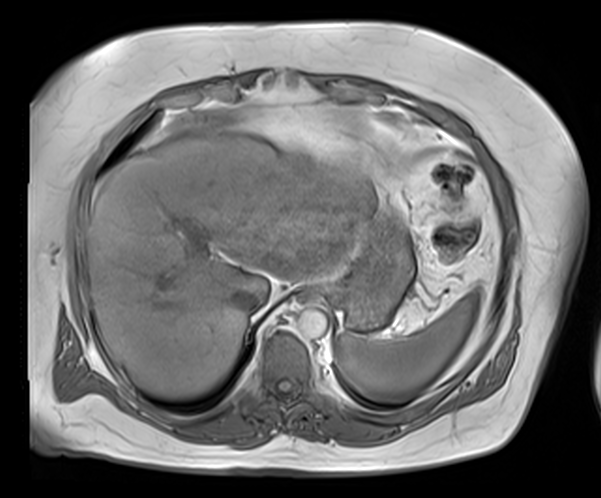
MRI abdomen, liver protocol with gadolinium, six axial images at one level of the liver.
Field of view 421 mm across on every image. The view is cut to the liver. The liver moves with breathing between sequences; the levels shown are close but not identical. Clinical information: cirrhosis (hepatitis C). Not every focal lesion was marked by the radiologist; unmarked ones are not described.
Image 1 of 6: Pre-contrast T1, fat suppression incomplete.
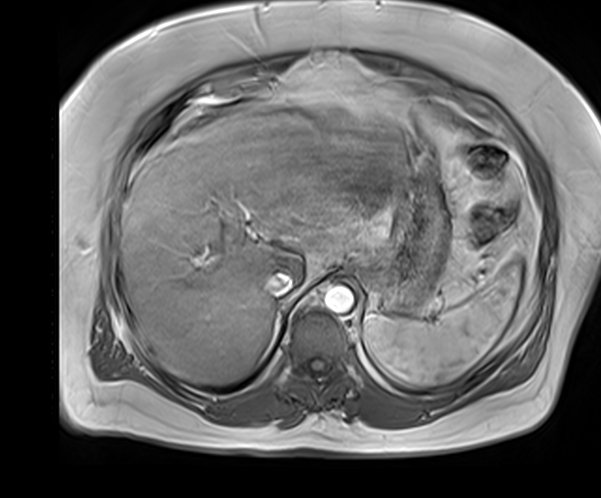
Image 2 of 6: Arterial phase T1, fat suppression incomplete.
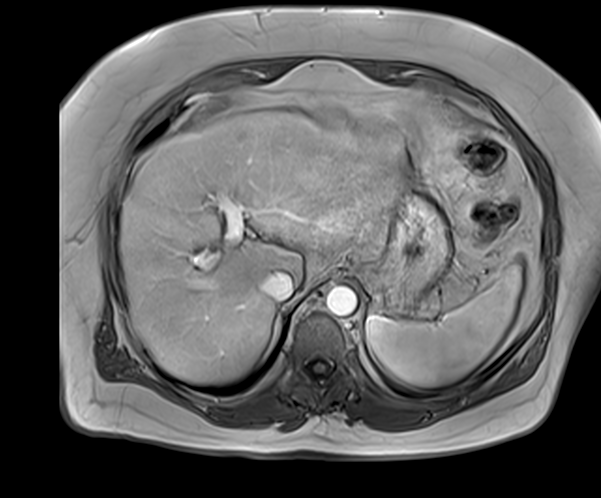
Image 3 of 6: Portal venous phase T1 with incomplete fat suppression.
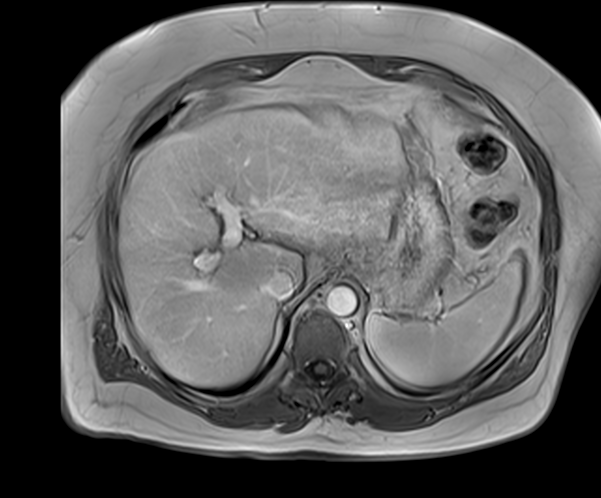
Image 4 of 6: Delayed phase T1, fat suppression incomplete.
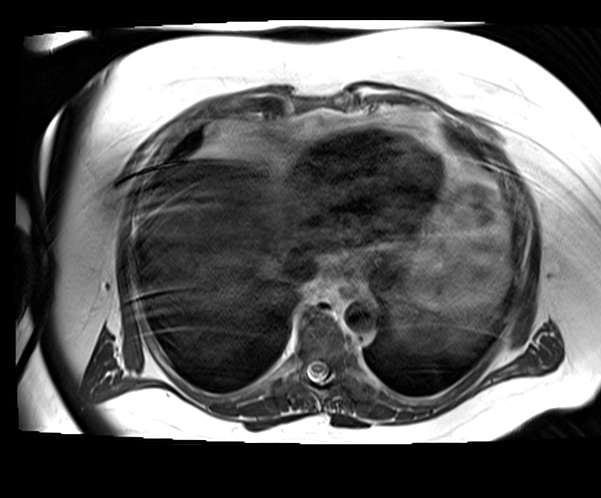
Image 5 of 6: T2, fat suppression incomplete.
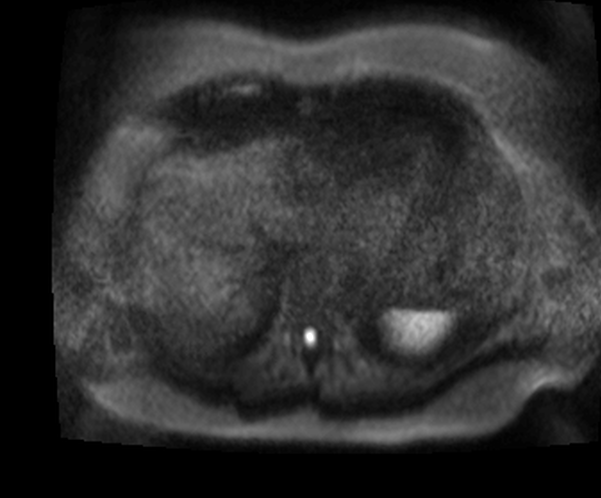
Image 6 of 6: Diffusion-weighted, high b-value (b = 600 s/mm²).
Impression: This patient had no HCC.